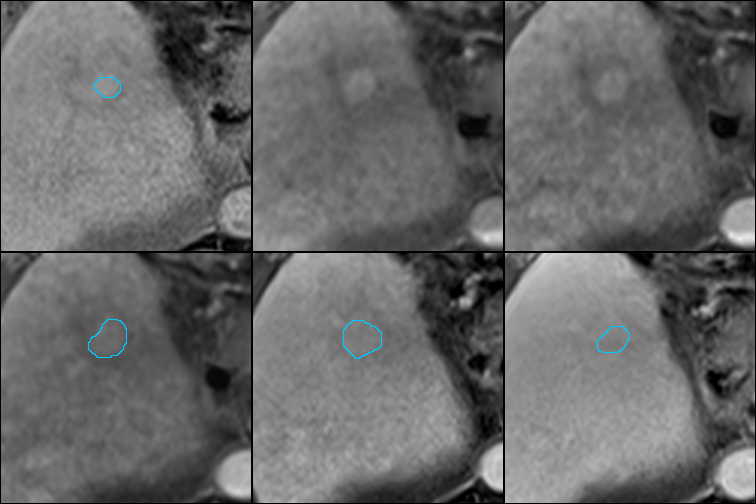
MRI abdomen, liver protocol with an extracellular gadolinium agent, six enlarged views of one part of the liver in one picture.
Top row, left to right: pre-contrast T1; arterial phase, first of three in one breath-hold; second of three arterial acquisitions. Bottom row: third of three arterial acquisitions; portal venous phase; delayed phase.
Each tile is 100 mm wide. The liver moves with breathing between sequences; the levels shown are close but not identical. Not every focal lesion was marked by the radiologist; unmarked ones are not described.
Description: A 1.8 cm segment V observation is seen. It is slightly brighter than the liver on pre-contrast T1. It is hyperintense in the arterial phase. It is about isointense to the liver in the portal venous phase. It shows washout in the delayed phase. The radiologist also recorded an enhancing capsule.
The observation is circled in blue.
Impression: Observation of 1.8 cm in segment V. Major features: arterial phase hyperenhancement, washout and an enhancing capsule. LI-RADS LR-5. HCC by imaging criteria.